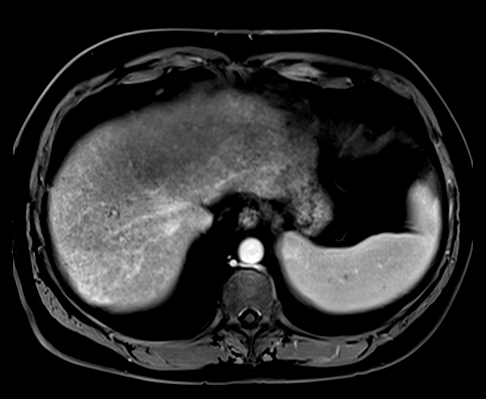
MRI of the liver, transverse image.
T1 fat-sat after contrast, delayed phase.
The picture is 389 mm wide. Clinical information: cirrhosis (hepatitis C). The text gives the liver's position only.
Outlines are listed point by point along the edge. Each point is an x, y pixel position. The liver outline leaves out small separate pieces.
Liver outline: 187,90 220,90 228,93 255,93 273,105 285,120 290,132 290,176 288,189 282,195 273,199 251,195 249,193 237,192 227,199 217,202 215,204 214,217 184,254 178,267 177,279 172,288 168,303 161,310 119,311 117,309 111,309 104,306 101,303 92,302 85,296 82,296 75,289 62,267 56,263 51,256 47,246 46,193 49,179 65,151 86,131 92,129 114,114 132,110 138,105 152,99 159,99 167,95 175,95.